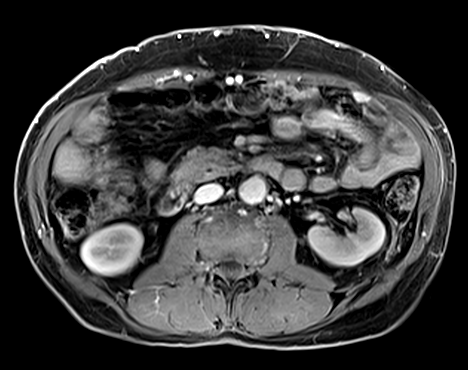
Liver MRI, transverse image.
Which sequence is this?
T1 fat-sat after contrast, portal venous phase.
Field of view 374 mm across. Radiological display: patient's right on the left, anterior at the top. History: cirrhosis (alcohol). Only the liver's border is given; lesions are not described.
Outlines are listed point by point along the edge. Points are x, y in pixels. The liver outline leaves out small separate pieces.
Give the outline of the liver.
The liver's border passes through 92,114 96,121 93,131 73,142 73,144 78,145 83,152 82,173 76,177 60,175 56,171 56,161 60,149 68,142 68,138 75,133 78,127 81,126.